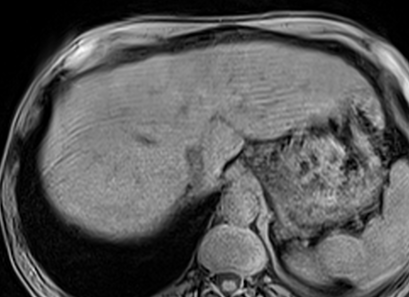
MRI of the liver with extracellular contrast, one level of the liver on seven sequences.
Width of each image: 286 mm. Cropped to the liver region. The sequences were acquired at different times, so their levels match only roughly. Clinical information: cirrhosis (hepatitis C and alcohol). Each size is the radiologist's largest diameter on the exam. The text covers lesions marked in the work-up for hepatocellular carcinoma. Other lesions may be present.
Image 1 of 7: Unenhanced T1 fat-sat. The 17 mm lesion in segment 8 has no correlate on pre-contrast T1.
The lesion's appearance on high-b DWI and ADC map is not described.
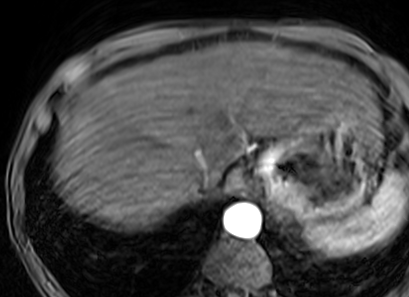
Image 2 of 7: Arterial phase T1 with fat suppression. The lesion is brighter than the liver in the arterial phase.
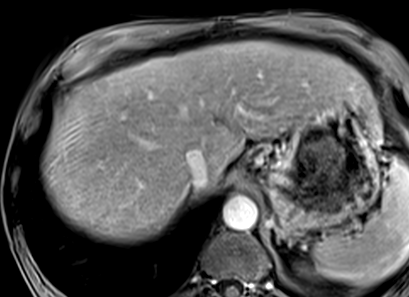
Image 3 of 7: Portal venous phase T1 with fat suppression. The lesion shows subtle washout in the portal venous phase and is bordered by an enhancing capsule.
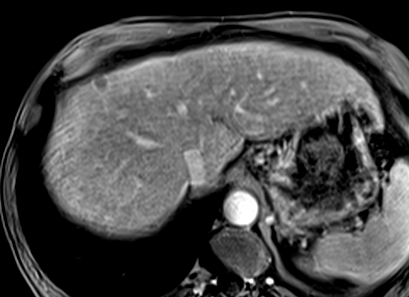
Image 4 of 7: T1 fat-sat after contrast, delayed phase. The lesion washes out in the delayed phase.
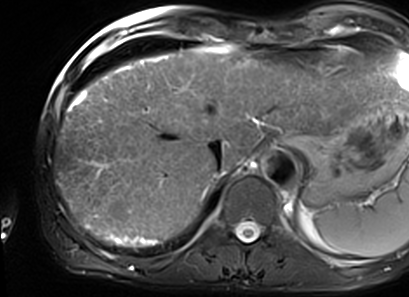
Image 5 of 7: T2 with fat suppression. The lesion cannot be told from the liver on T2.
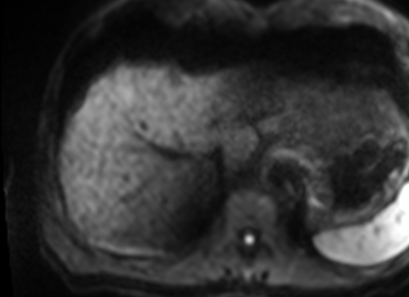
Image 6 of 7: Diffusion-weighted, high b-value (b = 800).
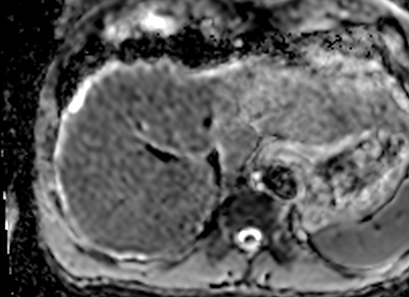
Image 7 of 7: ADC map.
It is cut away from its widest part on these views. Major features: arterial phase hyperenhancement, washout and an enhancing capsule. LR-5 (definitely HCC). Diagnosed as hepatocellular carcinoma on imaging.